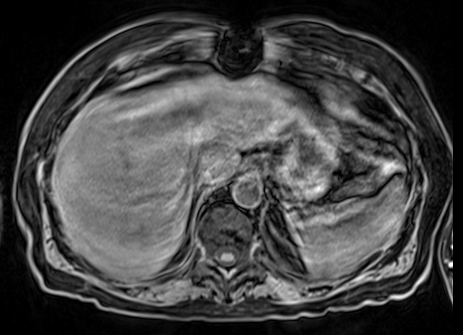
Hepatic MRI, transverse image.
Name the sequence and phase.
Pre-contrast T1 with fat suppression.
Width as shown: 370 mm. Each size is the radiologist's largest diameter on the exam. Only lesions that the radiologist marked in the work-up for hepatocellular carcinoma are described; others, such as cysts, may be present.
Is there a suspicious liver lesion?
Lesion in segments II and IV. It is hyperintense on pre-contrast T1.
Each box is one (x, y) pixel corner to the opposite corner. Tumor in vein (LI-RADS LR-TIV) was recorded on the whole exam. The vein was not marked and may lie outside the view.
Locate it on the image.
The lesion lies within (185, 118) to (223, 153).
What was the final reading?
Biopsy: well differentiated hepatocellular carcinoma.